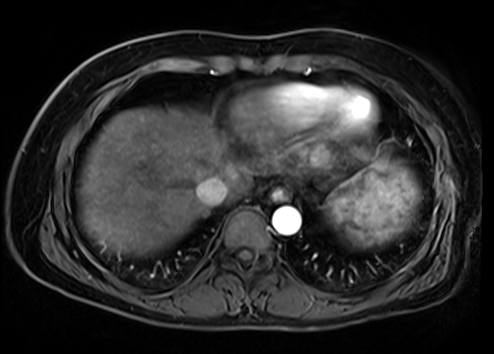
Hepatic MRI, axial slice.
Fat-suppressed T1, arterial phase.
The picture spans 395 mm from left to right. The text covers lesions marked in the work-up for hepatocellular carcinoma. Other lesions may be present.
A 37 mm mass in segment II is seen. It can be seen in the arterial phase. It is cut away from its widest part here.
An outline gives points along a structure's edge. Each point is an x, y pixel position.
Outline of the mass: 320,144 323,144 331,155 331,163 326,167 305,165 300,159 300,150 308,146 315,146. Reading of the full exam: LI-RADS category LR-5 (definitely HCC). HCC by imaging criteria.